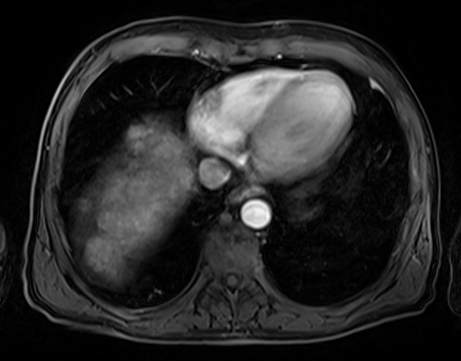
Hepatic MRI, axial slice.
T1 fat-sat after contrast, arterial phase.
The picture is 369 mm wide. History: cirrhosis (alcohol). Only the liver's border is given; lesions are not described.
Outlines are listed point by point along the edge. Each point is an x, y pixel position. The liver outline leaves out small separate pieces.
The liver's border passes through (155, 122) (163, 124) (185, 143) (192, 170) (192, 188) (153, 240) (137, 252) (119, 274) (115, 276) (108, 276) (92, 265) (88, 260) (88, 249) (91, 242) (95, 239) (99, 239) (105, 233) (100, 227) (98, 220) (98, 211) (101, 200) (117, 172) (124, 171) (129, 168) (137, 158) (129, 141) (132, 129) (145, 128).